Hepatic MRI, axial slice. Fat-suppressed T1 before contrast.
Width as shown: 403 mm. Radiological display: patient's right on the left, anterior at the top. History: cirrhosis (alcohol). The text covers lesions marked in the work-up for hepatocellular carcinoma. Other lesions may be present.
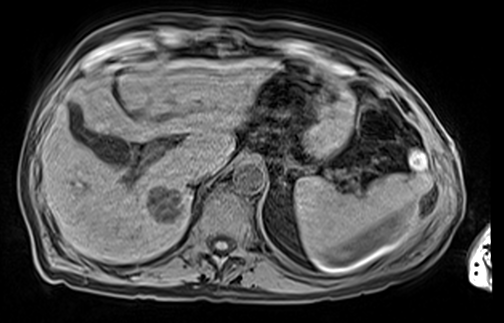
Description: This image shows a lesion of 35 mm in segment 7. It is darker than the liver on pre-contrast T1.
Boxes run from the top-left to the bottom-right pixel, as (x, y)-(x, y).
The lesion lies within (141, 186)-(184, 225).
IMPRESSION: With all sequences, the radiologist's category is LR-5, definitely HCC. Tissue diagnosis: well differentiated HCC.